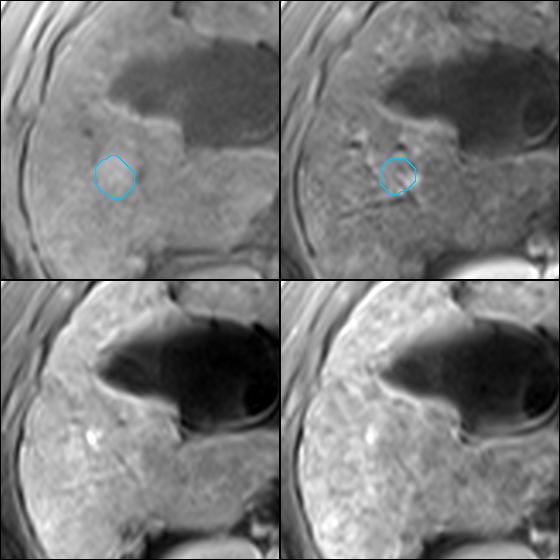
Hepatic MRI with gadolinium, four enlarged views of one part of the liver in one picture.
Top row, left to right: pre-contrast T1; arterial phase. Bottom row: portal venous phase; delayed phase.
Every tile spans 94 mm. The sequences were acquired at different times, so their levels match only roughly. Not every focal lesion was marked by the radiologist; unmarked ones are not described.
FINDINGS: A 1.6 cm observation in segment 5 is seen. It is hyperintense on pre-contrast T1. It is brighter than the liver in the arterial phase. It is not visible in the portal venous phase or in the delayed phase.
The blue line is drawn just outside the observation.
Impression: 1.6 cm segment 5 observation. LR-3, intermediate probability of malignancy. Recorded as a presumed dysplastic nodule; not diagnosed as HCC.